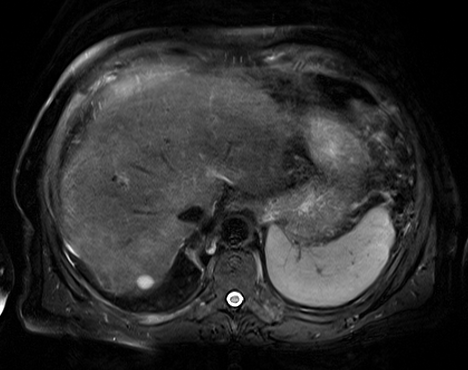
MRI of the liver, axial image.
T2 fat-sat.
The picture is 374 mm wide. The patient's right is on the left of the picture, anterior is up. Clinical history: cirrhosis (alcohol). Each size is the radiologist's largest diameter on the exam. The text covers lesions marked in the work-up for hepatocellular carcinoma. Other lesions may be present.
There is a 15 mm nodule in segment VII. It is markedly hyperintense on T2.
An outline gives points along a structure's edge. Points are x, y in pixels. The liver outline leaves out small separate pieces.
Outline of the nodule: 143,274 150,276 154,281 149,288 139,287 138,285 137,279.
Liver outline: 181,79 213,79 224,81 251,91 263,99 282,119 289,130 293,149 291,173 282,184 267,194 251,194 237,188 229,187 225,188 210,203 208,208 203,208 200,205 195,204 183,209 177,214 176,219 190,224 191,227 178,244 159,275 143,288 131,289 120,287 111,284 90,269 81,259 68,238 66,229 66,186 69,167 74,158 87,145 96,128 109,115 135,97 148,94 158,87.